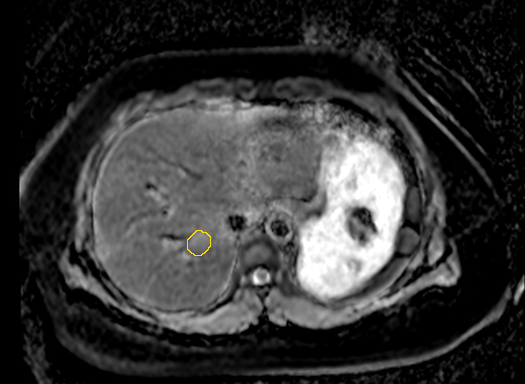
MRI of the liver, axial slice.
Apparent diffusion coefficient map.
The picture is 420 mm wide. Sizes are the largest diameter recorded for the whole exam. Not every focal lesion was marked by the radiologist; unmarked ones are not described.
Findings: This image shows a 21 mm lesion in segment VII. It can be seen on the ADC map.
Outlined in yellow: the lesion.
IMPRESSION: Reading of the full exam: LI-RADS LR-5. Biopsy showed well differentiated hepatocellular carcinoma.